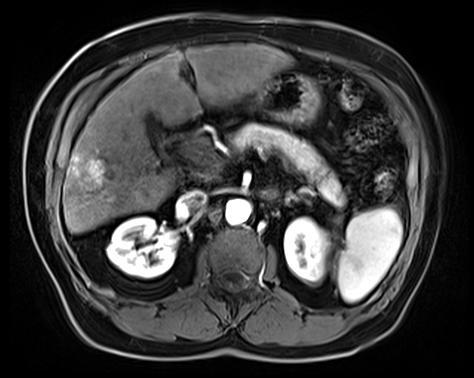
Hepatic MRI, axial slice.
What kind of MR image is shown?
Fat-suppressed T1, arterial phase.
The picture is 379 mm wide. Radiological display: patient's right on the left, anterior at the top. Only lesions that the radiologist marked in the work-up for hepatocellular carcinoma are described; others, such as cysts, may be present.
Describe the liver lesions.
63 mm mass in segments V, VI, VII and VIII. It shows arterial phase hyperenhancement.
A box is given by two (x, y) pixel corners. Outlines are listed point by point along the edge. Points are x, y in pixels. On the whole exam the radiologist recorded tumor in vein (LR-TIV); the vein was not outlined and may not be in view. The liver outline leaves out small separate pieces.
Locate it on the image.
Bounding box of the mass: (66, 153)-(114, 201).
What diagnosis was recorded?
Biopsy: hepatocellular carcinoma.
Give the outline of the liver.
The outline of the liver runs through (227, 47) (256, 47) (262, 50) (270, 50) (285, 56) (288, 62) (272, 69) (264, 79) (225, 103) (211, 101) (203, 104) (199, 96) (196, 99) (202, 110) (175, 125) (168, 125) (161, 120) (156, 112) (148, 112) (142, 119) (147, 146) (156, 168) (160, 172) (171, 174) (169, 187) (153, 205) (126, 208) (76, 229) (72, 225) (68, 211) (69, 171) (83, 142) (84, 134) (98, 112) (142, 71) (177, 56) (183, 57) (180, 63) (180, 78) (195, 95) (197, 93) (195, 71) (185, 55) (191, 52) (225, 49).